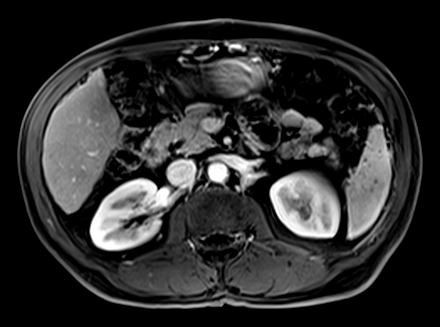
MRI abdomen, liver protocol, axial slice.
T1 fat-sat after contrast, portal venous phase.
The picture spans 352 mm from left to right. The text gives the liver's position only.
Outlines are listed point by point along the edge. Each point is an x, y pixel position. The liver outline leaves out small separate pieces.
The outline of the liver runs through 98,72 100,73 112,100 118,109 123,124 128,132 128,140 113,155 103,171 100,180 74,211 64,212 55,203 47,190 44,150 45,115 47,111 54,106 55,101 58,100 67,89.